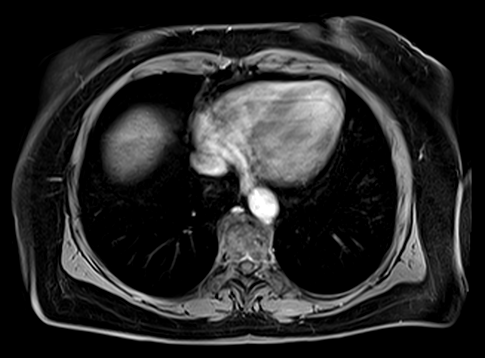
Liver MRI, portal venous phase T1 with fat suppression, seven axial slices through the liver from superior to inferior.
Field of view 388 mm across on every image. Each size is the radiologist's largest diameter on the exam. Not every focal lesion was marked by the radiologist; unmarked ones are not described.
(1/7)
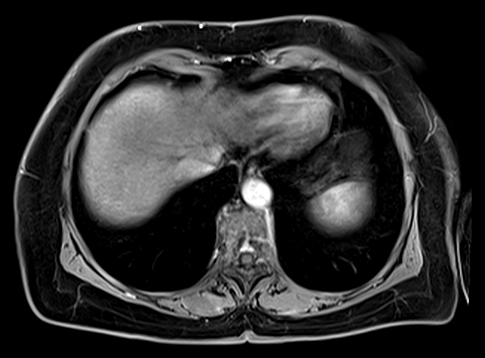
(2/7)
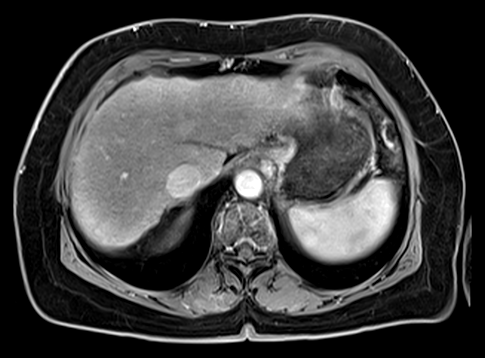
(3/7)
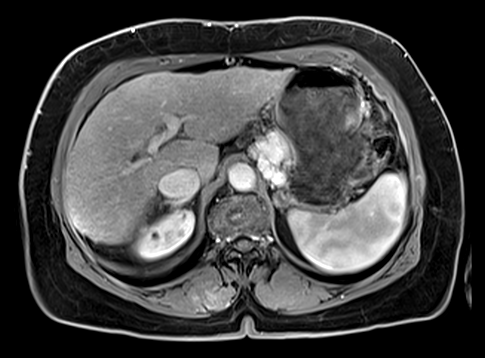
(4/7)
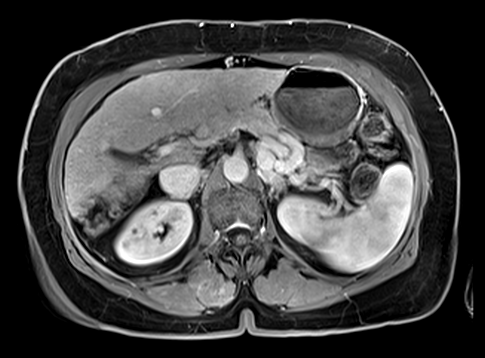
(5/7)
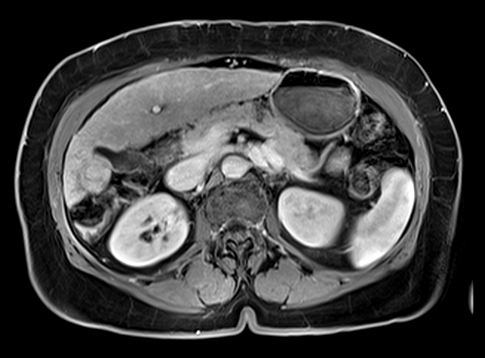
(6/7) A 30 mm observation in segment 5 shows no washout in the portal venous phase.
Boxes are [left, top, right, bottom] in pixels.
The observation in segment 5 lies within [81, 160, 109, 193].
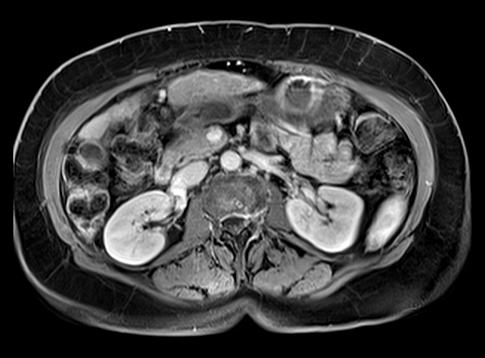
(7/7)
Reading: The 13 mm observation in segment 8 cannot be told from the liver in the portal venous phase. The observation of 16 mm in segment 4 has no correlate in the portal venous phase.
Summary: Marked on the whole exam (three): 16 mm segment 4 observation, LR-3, presumed dysplastic nodule; 13 mm observation in segment 8, LR-3, presumed dysplastic nodule; 30 mm segment 5 observation, LR-5, biopsy-proven HCC. Recorded pattern: single tumor; Barcelona criteria: early stage. Background: cirrhosis. The radiologist recorded moderate cirrhotic distortion, a nodular contour and varices as a sign of portal hypertension.